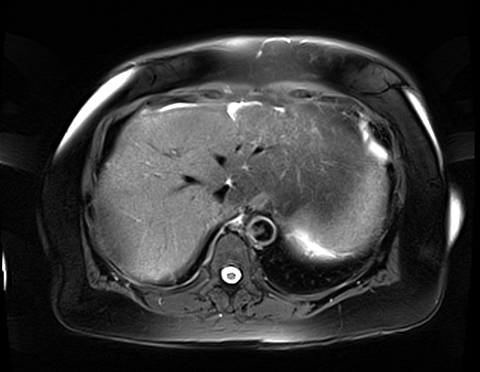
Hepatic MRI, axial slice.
Fat-suppressed T2.
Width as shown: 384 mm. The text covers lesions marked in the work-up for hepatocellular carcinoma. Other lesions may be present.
- Impression: This patient had no HCC. Background: cirrhosis.